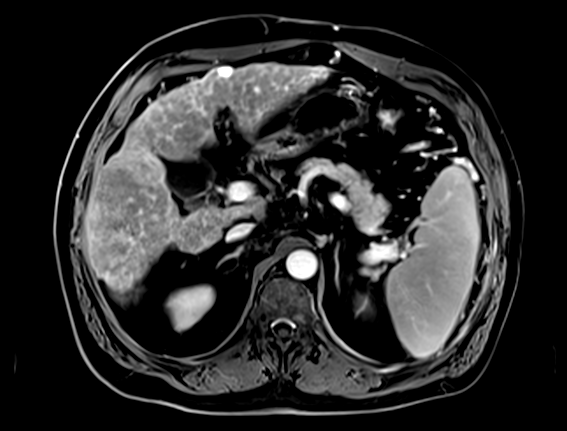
MRI abdomen, liver protocol, axial slice.
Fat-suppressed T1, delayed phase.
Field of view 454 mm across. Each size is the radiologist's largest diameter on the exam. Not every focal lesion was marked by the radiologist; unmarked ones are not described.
Findings: There is a lesion of 48 mm in segment 5. It is brighter than the liver in the delayed phase and is bordered by an enhancing capsule. Washout in the delayed phase was recorded for this lesion but is not obvious on this image.
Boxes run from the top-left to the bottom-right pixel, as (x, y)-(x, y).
Position of the lesion: (124, 147)-(162, 183).